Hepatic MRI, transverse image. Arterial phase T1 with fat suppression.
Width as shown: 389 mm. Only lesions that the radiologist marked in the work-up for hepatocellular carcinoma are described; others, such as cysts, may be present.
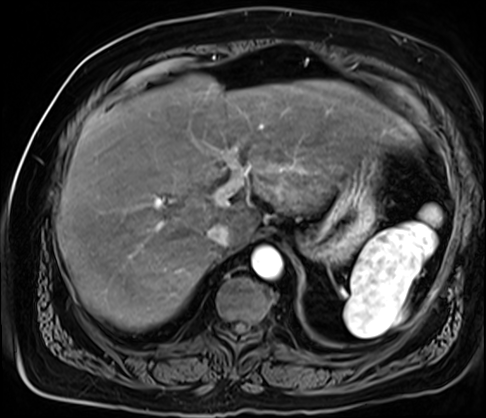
Impression: No HCC was found on this exam. Chronic liver disease without cirrhosis.
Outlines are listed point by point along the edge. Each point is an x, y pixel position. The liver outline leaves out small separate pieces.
The outline of the liver runs through (196, 77) (213, 79) (224, 93) (292, 86) (307, 81) (342, 82) (384, 99) (405, 120) (418, 144) (405, 149) (379, 149) (363, 155) (334, 185) (320, 208) (310, 213) (289, 213) (260, 195) (253, 183) (252, 159) (246, 149) (239, 143) (221, 148) (219, 155) (226, 163) (226, 175) (212, 185) (204, 202) (209, 207) (222, 210) (231, 209) (243, 202) (249, 210) (259, 214) (259, 224) (239, 248) (230, 251) (229, 225) (224, 221) (216, 221) (204, 234) (224, 247) (226, 254) (209, 267) (164, 320) (151, 327) (124, 327) (95, 312) (86, 303) (78, 291) (68, 263) (61, 222) (78, 148) (86, 133) (114, 110) (161, 88).